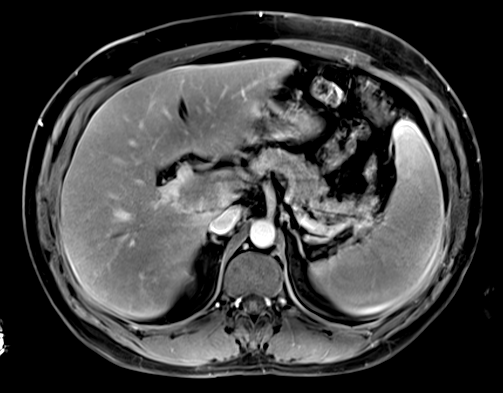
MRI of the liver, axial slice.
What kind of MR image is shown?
Delayed phase T1 with fat suppression.
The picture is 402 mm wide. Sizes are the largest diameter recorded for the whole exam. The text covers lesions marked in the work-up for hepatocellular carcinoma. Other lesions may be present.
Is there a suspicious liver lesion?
70 mm segment 1 lesion. It is darker than the liver in the delayed phase (washout). An enhancing capsule in the delayed phase was recorded for this lesion.
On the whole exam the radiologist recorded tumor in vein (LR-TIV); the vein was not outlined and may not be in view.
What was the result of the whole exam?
Recorded as hepatocellular carcinoma.